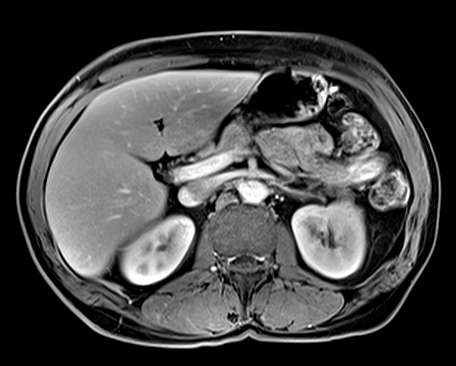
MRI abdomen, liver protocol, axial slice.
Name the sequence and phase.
Fat-suppressed T1, portal venous phase.
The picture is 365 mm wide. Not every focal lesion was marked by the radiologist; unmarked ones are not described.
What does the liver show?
This patient had no HCC. No cirrhosis was recorded.
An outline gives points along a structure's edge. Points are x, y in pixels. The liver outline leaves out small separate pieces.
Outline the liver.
The outline of the liver runs through 168,72 211,72 213,74 256,75 257,78 239,101 221,117 212,131 211,136 200,146 176,153 170,152 170,148 168,146 164,146 163,150 157,156 150,159 134,152 127,152 125,154 127,157 142,163 150,171 150,178 163,187 165,190 165,200 163,202 162,209 154,220 117,246 110,261 102,270 99,272 87,272 82,270 74,266 66,257 54,233 53,226 48,216 47,187 48,177 50,175 53,162 63,149 66,141 87,113 92,103 99,96 110,90 135,83 154,75 166,74.